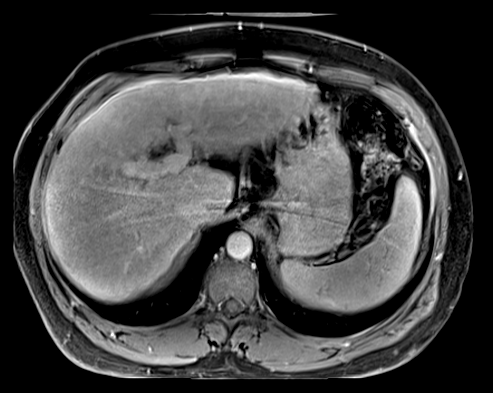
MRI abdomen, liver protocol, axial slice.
Delayed phase T1 with fat suppression.
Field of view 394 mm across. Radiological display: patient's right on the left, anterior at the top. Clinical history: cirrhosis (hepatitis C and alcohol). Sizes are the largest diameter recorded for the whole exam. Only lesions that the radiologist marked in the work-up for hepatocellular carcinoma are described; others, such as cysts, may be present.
Description: This image shows an observation in segment 8. It is darker than the liver in the delayed phase (washout). The radiologist also recorded an enhancing capsule in the delayed phase.
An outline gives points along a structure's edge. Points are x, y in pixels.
Outline of the observation: 98,167 105,167 107,169 111,183 111,189 104,191 88,189 82,186 81,180 85,175 90,170.
IMPRESSION: Reading of the full exam: LI-RADS category LR-5 (definitely HCC). HCC by imaging criteria.